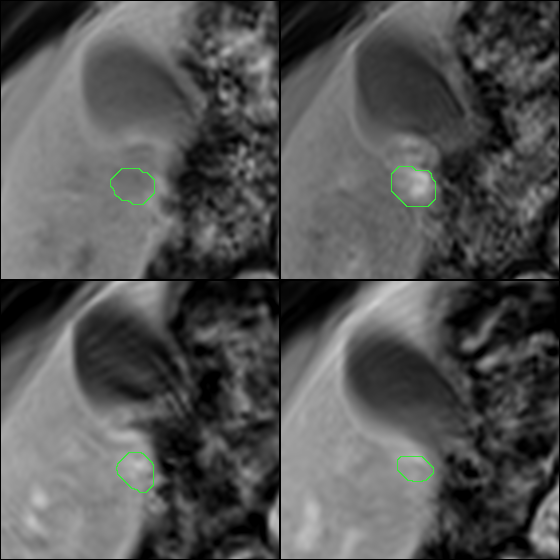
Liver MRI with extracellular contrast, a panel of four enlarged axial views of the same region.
Top row, left to right: pre-contrast T1; arterial phase. Bottom row: portal venous phase; delayed phase.
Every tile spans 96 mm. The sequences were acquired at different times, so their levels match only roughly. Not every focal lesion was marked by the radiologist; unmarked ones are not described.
FINDINGS: There is a 1.8 cm segment V observation. It is hypointense on pre-contrast T1. It shows arterial phase hyperenhancement. It remains hyperintense to the liver in the portal venous phase without washout and has no enhancing capsule. It is about isointense to the liver in the delayed phase.
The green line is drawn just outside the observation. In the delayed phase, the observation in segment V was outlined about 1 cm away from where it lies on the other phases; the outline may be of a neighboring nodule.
Impression: 1.8 cm observation in segment V. LR-5 (definitely HCC). Diagnosed as hepatocellular carcinoma on imaging.